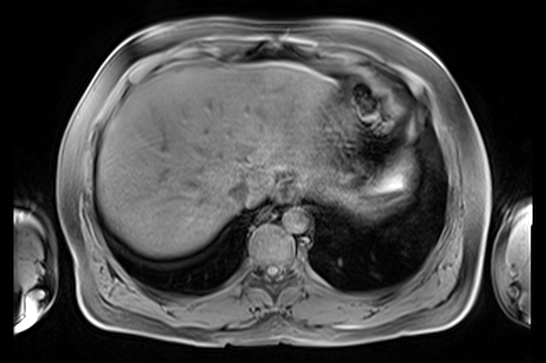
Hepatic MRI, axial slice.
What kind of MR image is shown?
Fat-suppressed T1 before contrast.
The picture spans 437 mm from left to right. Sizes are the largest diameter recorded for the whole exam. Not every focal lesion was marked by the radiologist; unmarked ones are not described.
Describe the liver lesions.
No hepatocellular carcinoma was diagnosed in this patient. The liver is cirrhotic.